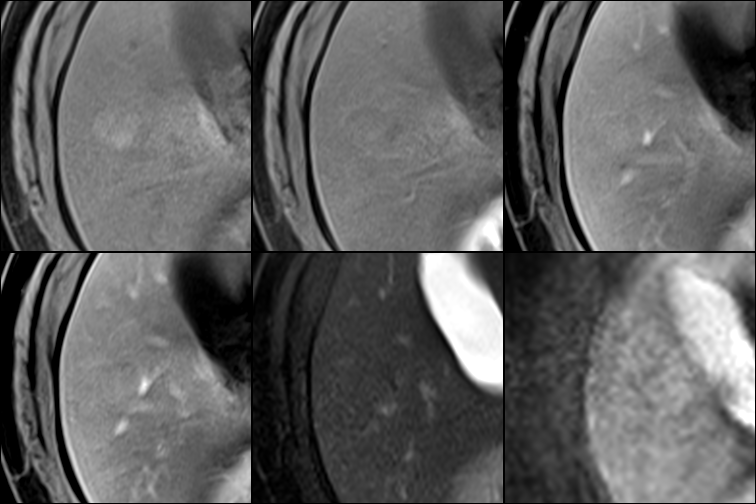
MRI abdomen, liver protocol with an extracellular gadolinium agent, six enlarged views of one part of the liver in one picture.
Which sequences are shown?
Top row, left to right: pre-contrast T1; arterial phase; portal venous phase. Bottom row: delayed phase; fat-suppressed T2; high-b DWI.
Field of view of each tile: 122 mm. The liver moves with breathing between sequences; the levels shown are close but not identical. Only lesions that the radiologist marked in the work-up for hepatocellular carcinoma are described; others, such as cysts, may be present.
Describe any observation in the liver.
There is a 24 mm observation in segment V. It is mildly hyperintense on pre-contrast T1. It has no correlate in the arterial phase, in the portal venous phase, in the delayed phase, on T2 or on high b-value diffusion.
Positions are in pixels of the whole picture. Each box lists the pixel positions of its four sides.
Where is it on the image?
On the pre-contrast T1 tile, the observation lies within left=92, top=107, right=137, bottom=148.
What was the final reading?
24 mm segment V observation. LI-RADS category LR-3 (intermediate probability of malignancy). The radiologist's working diagnosis was a dysplastic nodule.